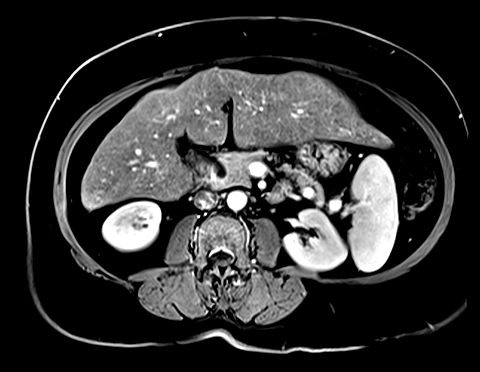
MRI of the liver, axial slice.
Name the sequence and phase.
Portal venous phase T1 with fat suppression.
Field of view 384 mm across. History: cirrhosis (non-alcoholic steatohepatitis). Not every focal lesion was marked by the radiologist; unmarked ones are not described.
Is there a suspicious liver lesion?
No hepatocellular carcinoma was diagnosed in this patient.